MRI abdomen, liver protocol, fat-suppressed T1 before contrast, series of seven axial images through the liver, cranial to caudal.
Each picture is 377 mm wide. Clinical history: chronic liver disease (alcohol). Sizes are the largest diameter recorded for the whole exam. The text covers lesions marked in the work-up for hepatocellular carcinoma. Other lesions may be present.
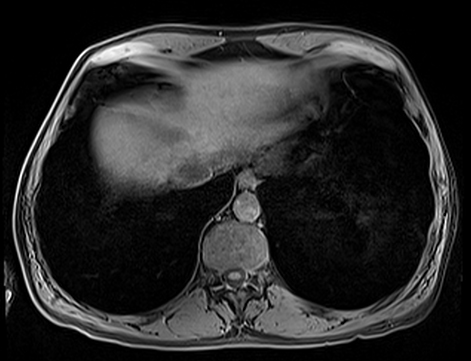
Image 1
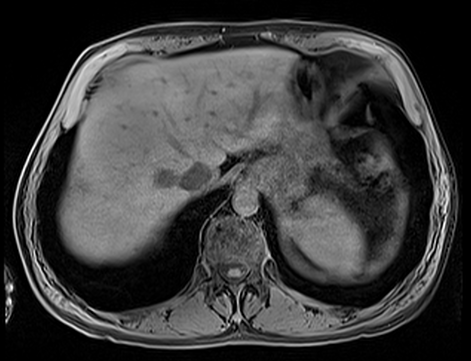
Image 2
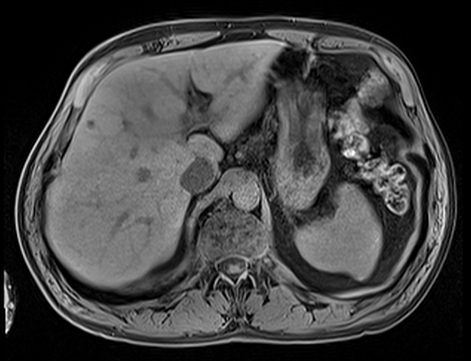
Image 3
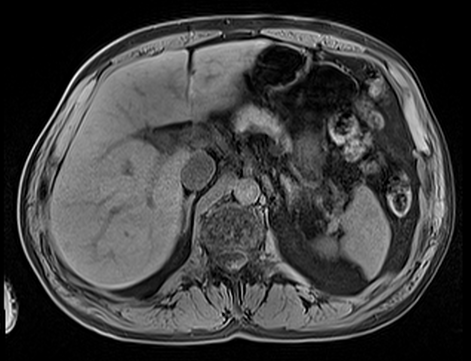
Image 4
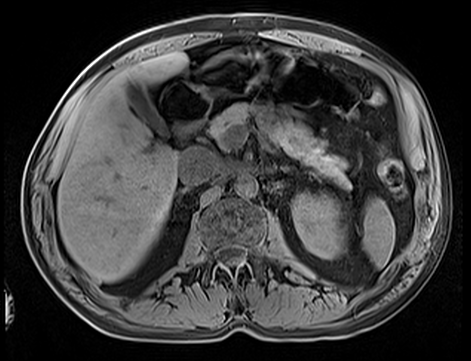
Image 5
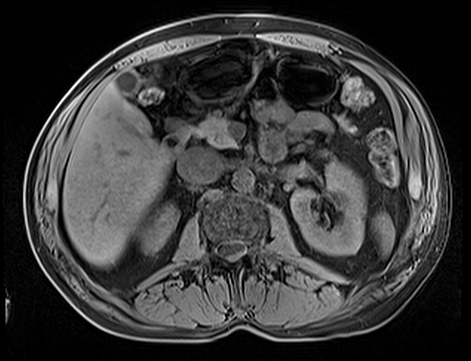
Image 6
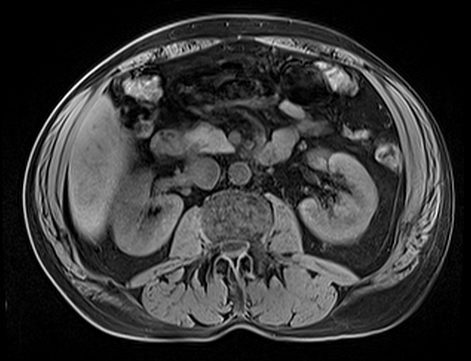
Image 7
Impression: This patient had no HCC.